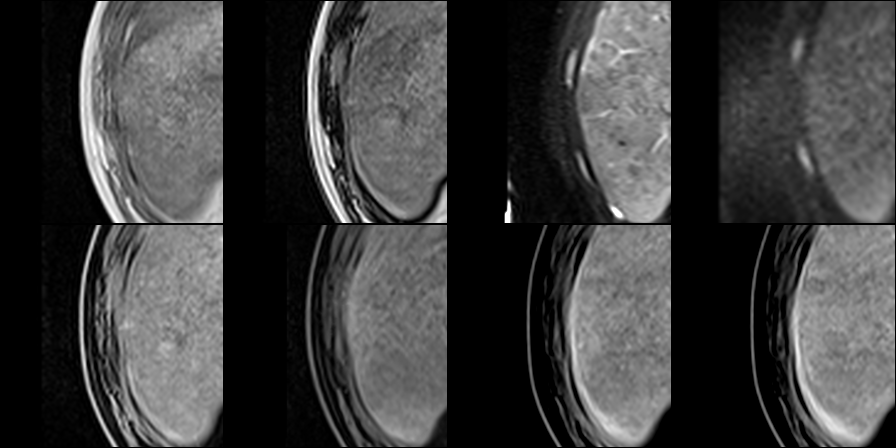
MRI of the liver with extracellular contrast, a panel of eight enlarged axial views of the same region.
Tiles from left to right. Upper row: in-phase T1; opposed-phase T1; fat-suppressed T2; high-b DWI. Lower row: pre-contrast T1; arterial phase; portal venous phase; delayed phase.
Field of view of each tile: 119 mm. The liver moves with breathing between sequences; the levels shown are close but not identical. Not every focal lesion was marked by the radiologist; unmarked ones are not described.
{"impression": "No HCC was found on this exam. The liver is cirrhotic."}